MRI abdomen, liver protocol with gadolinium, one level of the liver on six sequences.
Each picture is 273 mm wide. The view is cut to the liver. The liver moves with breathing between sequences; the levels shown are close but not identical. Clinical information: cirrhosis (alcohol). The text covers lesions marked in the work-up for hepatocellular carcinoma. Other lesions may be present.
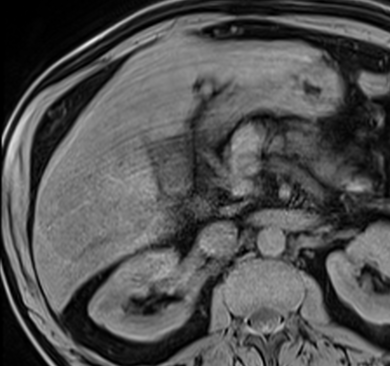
(1/6) Fat-suppressed T1 before contrast.
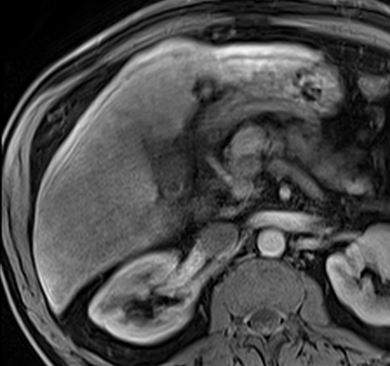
(2/6) Fat-suppressed T1, arterial phase.
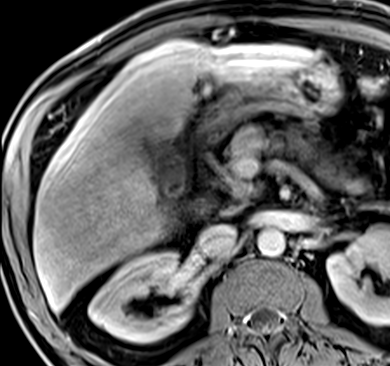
(3/6) T1 fat-sat after contrast, portal venous phase.
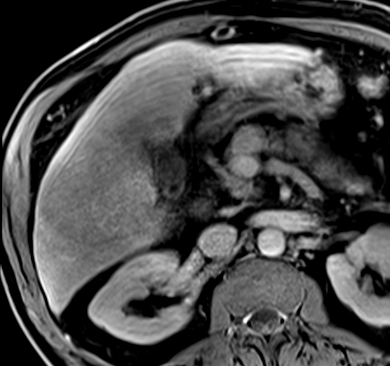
(4/6) Fat-suppressed T1, delayed phase.
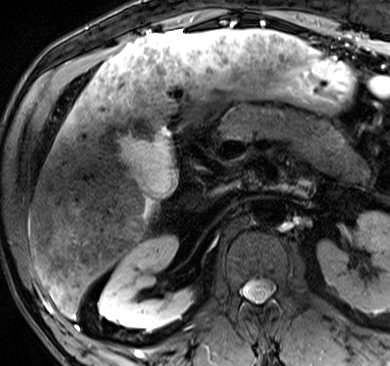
(5/6) T2 with fat suppression.
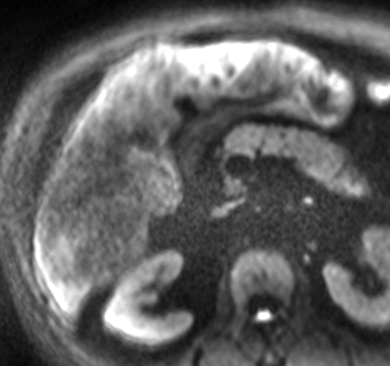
(6/6) DWI at high b-value (b = 600 s/mm²).
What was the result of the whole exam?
No hepatocellular carcinoma was diagnosed in this patient.